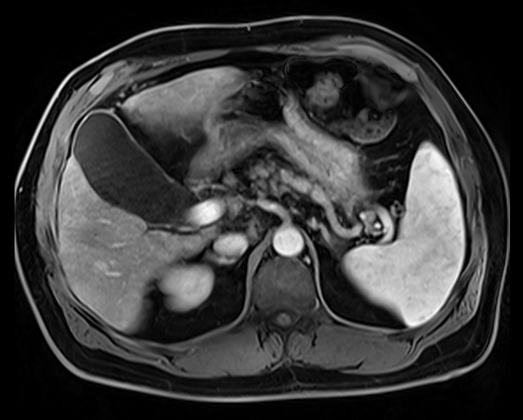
Hepatic MRI, transverse image.
T1 fat-sat after contrast, arterial phase.
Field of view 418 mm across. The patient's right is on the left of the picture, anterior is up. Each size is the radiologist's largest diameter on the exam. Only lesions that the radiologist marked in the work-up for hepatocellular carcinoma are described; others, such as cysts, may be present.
FINDINGS: This image shows an observation of 21 mm in segment 6. It shows arterial phase hyperenhancement. This slice passes off its center.
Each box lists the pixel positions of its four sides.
The observation lies within left=95, top=261, right=107, bottom=276.
Summary: With all sequences, the radiologist's category is LR-3, intermediate probability of malignancy. The radiologist's working diagnosis was a dysplastic nodule.